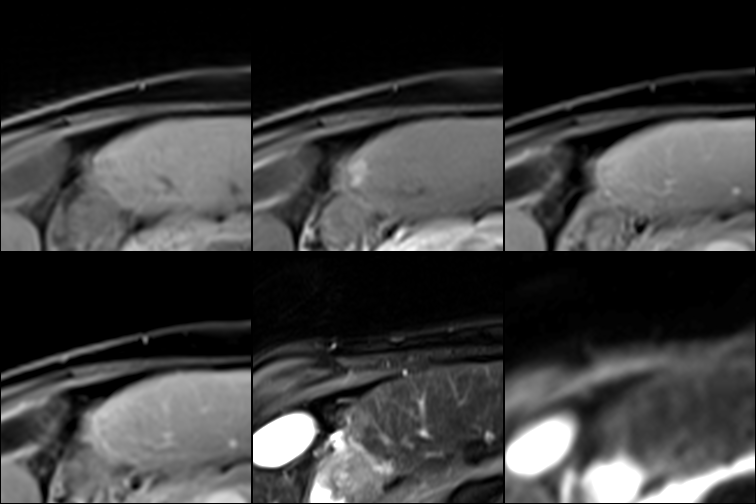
Hepatic MRI with an extracellular gadolinium agent, a panel of six enlarged axial views of the same region.
Top row, left to right: pre-contrast T1; arterial phase; portal venous phase. Bottom row: delayed phase; fat-suppressed T2; high-b DWI.
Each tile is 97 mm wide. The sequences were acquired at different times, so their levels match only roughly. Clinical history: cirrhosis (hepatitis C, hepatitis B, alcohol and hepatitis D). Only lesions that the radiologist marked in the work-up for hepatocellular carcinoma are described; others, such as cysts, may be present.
- Findings: There is a nodule of 12 mm in segment 3. It is about isointense to the liver on pre-contrast T1. It enhances more than the liver in the arterial phase. It has high signal on T2. It is not visible in the portal venous phase, in the delayed phase or on high b-value diffusion.
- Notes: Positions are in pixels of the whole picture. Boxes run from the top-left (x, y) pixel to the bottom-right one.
- Position: On the arterial phase tile, the 12 mm nodule in segment 3 lies within (348, 156) to (365, 186).
- Impression: 12 mm segment 3 nodule. Major features: arterial phase hyperenhancement. LR-4, probably HCC. The major features alone give LR-3; ancillary features allow a step up to LR-4. Recorded as a presumed dysplastic nodule; not diagnosed as HCC. Another marked finding is a 26 mm nodule in segment 3 (LR-5, biopsy-proven HCC).